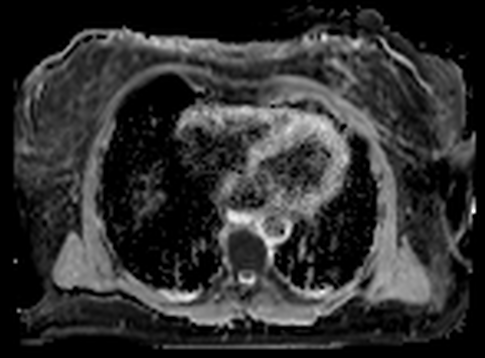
MRI abdomen, liver protocol, ADC map, seven axial slices through the liver from superior to inferior.
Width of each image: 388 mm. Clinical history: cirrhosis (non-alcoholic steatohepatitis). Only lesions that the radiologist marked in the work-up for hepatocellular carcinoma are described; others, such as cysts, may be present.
Image 1 of 7
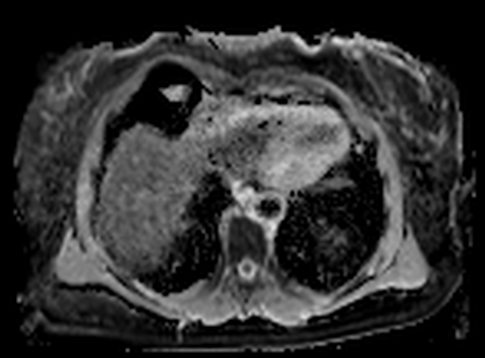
Image 2 of 7
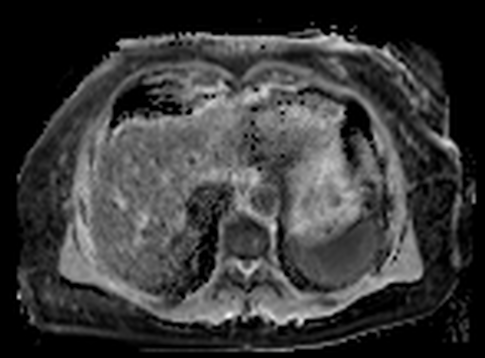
Image 3 of 7
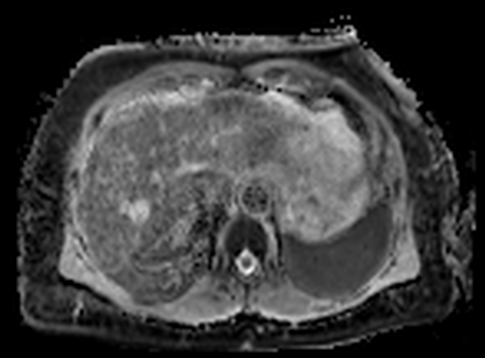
Image 4 of 7
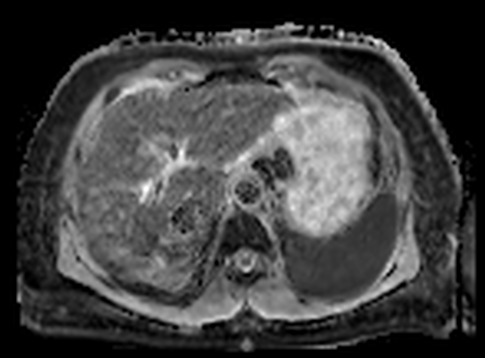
Image 5 of 7
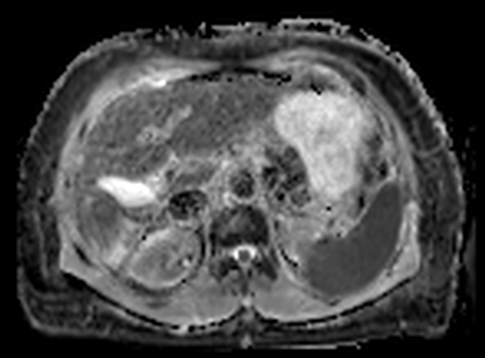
Image 6 of 7: A 30 mm segment 5 mass is visible on the ADC map.
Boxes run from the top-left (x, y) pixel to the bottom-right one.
The mass in segment 5 lies within (93, 197) to (115, 219).
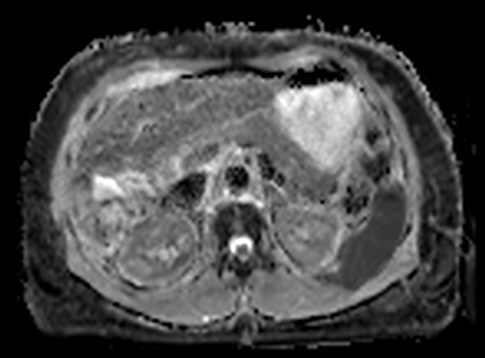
Image 7 of 7
The nodule of 13 mm in segment 8 has no correlate on the ADC map. The nodule of 16 mm in segment 4 has no correlate on the ADC map. Marked on the whole exam (three): nodule of 16 mm in segment 4, LR-3, presumed dysplastic nodule; 30 mm segment 5 mass, LR-5, biopsy-proven HCC; nodule of 13 mm in segment 8, LR-3, presumed dysplastic nodule. Recorded pattern: single tumor; Barcelona criteria: early stage. The radiologist recorded moderate cirrhotic distortion, a nodular contour and varices as a sign of portal hypertension.